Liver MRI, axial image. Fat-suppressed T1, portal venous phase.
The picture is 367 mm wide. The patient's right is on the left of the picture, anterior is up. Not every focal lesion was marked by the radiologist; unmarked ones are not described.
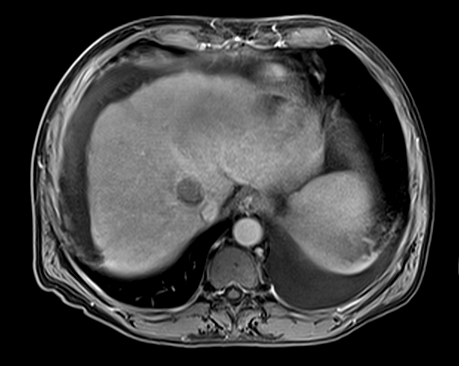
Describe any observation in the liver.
28 mm observation in segment 8. It is darker than the liver in the portal venous phase. An enhancing capsule in the portal venous phase was recorded for this lesion.
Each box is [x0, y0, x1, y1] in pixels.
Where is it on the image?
Position of the observation: [178, 178, 203, 206]. A second reader placed it within [176, 176, 203, 208].